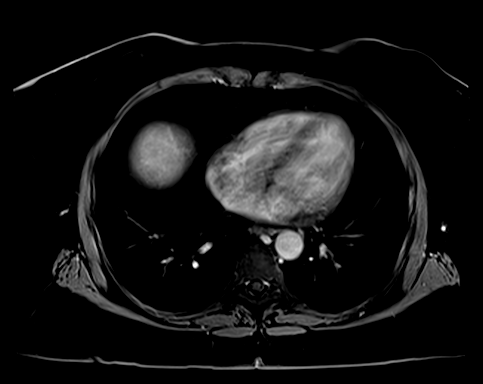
MRI of the liver, fat-suppressed T1, delayed phase, seven axial slices through the liver from superior to inferior.
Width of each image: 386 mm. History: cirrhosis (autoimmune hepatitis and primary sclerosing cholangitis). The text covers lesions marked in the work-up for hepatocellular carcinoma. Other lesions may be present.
(1/7)
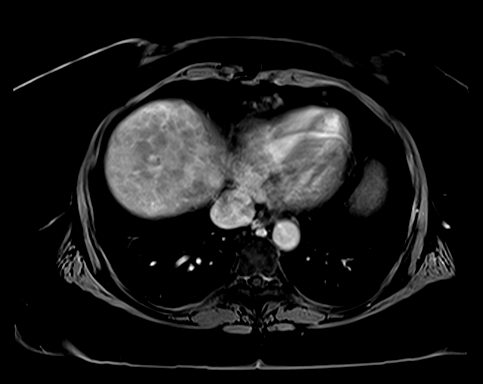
(2/7)
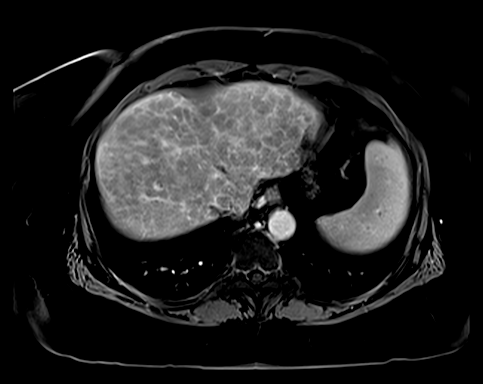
(3/7)
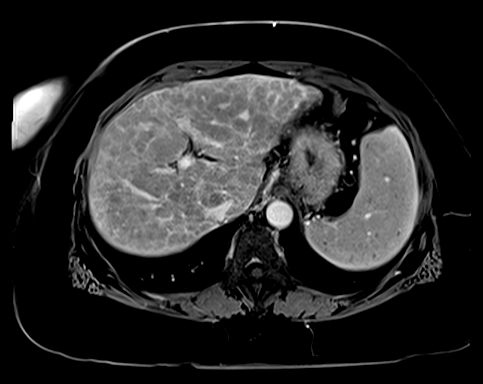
(4/7)
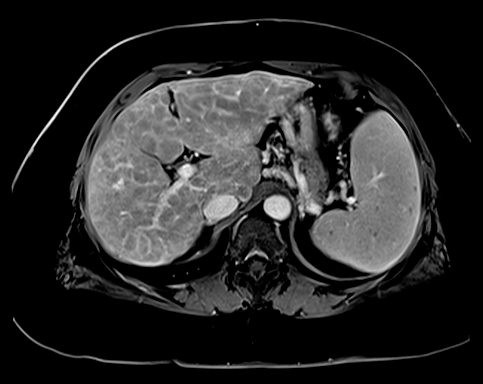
(5/7)
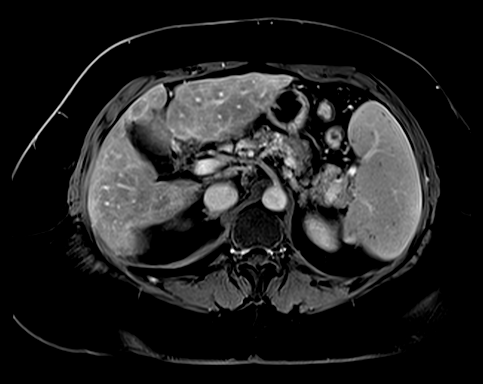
(6/7)
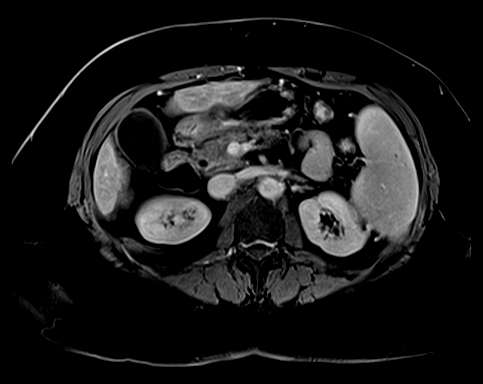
(7/7)
This patient had no HCC.